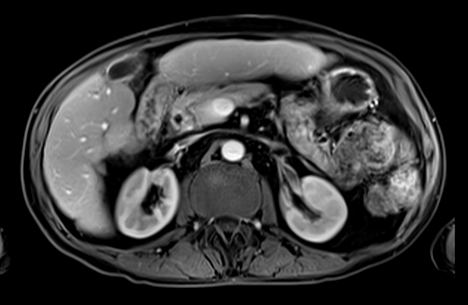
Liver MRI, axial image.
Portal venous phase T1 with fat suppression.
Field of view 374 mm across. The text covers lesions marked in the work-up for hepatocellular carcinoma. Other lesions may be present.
This image shows an observation of 26 mm in segment III. It is darker than the liver in the portal venous phase (washout). It is cut away from its widest part here. An enhancing capsule in the portal venous phase was recorded for this lesion.
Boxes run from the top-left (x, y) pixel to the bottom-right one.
Position of the observation: (146, 75) to (171, 100). On the whole exam it was read as LI-RADS category LR-5 (definitely HCC). Tissue diagnosis: poorly differentiated HCC.